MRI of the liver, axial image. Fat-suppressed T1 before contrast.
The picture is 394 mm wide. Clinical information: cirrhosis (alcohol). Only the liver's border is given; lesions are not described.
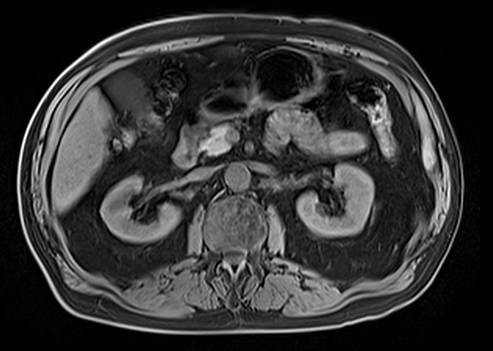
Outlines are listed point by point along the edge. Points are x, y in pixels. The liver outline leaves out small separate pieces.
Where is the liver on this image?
Liver outline: 90,91 98,93 109,117 109,157 85,195 78,200 74,206 63,212 52,204 52,177 54,174 55,159 60,149 61,139.